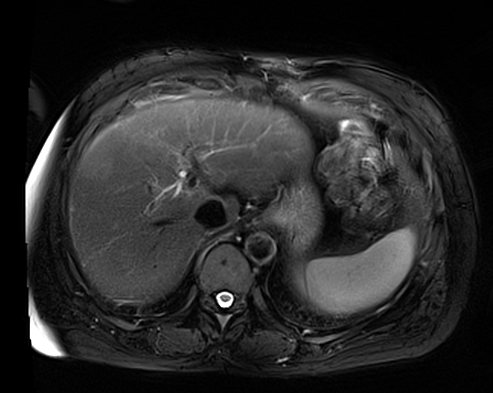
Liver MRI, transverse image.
Fat-suppressed T2.
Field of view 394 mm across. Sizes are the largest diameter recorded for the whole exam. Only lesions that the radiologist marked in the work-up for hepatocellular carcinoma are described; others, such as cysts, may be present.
35 mm segment 8 lesion. It is mildly hyperintense on T2.
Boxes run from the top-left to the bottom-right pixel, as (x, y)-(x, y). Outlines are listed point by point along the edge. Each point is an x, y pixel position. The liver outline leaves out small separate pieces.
Position of the lesion: (79, 150)-(111, 180). On the whole exam it was read as LR-5, definitely HCC. Tissue diagnosis: well differentiated HCC.
The outline of the liver runs through (197, 101) (228, 101) (230, 103) (263, 106) (279, 109) (283, 112) (299, 117) (306, 123) (309, 136) (311, 138) (311, 164) (305, 171) (297, 172) (280, 181) (258, 196) (248, 195) (240, 187) (236, 186) (223, 186) (216, 189) (214, 192) (219, 196) (232, 197) (238, 204) (238, 210) (229, 218) (225, 214) (225, 210) (220, 200) (209, 199) (194, 211) (194, 219) (200, 224) (202, 229) (192, 242) (178, 273) (171, 283) (162, 292) (151, 297) (108, 297) (102, 294) (94, 285) (83, 266) (79, 250) (77, 248) (73, 228) (73, 215) (71, 213) (71, 190) (73, 188) (74, 176) (97, 140) (118, 123) (161, 106) (169, 104) (195, 103).